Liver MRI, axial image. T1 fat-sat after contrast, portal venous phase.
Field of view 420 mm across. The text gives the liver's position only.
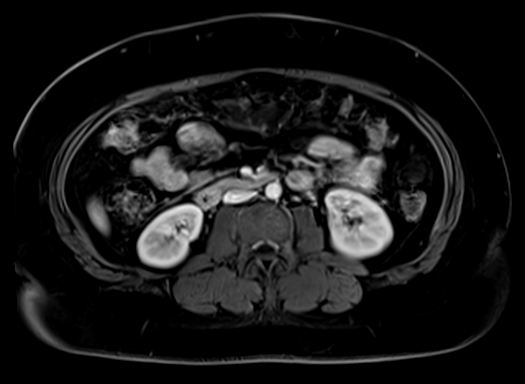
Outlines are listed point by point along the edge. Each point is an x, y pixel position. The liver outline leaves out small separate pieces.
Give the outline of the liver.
The outline of the liver runs through 91,195 99,199 111,221 108,234 97,229 85,212 85,204.